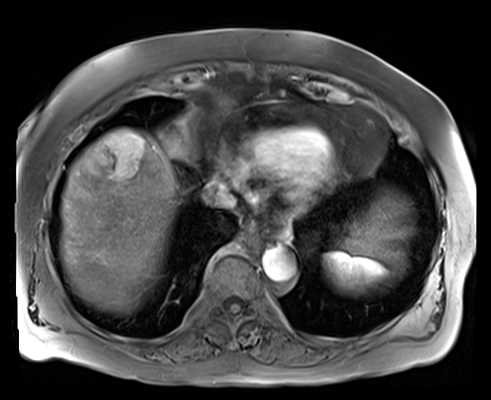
Liver MRI, axial slice.
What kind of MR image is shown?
T1 fat-sat after contrast, arterial phase.
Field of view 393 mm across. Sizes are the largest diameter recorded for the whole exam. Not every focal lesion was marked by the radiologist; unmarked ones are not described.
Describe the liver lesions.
57 mm segment 8 lesion. It shows arterial phase hyperenhancement.
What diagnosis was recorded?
On the whole exam it was read as LI-RADS LR-5. HCC by imaging criteria.